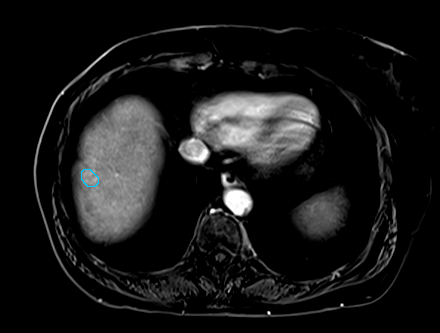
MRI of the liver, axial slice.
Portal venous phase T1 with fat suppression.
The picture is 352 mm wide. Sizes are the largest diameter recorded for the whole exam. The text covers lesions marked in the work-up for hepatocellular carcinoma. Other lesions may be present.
Reading: There is a 14 mm segment 7 observation. It has nearly the same signal as the liver in the portal venous phase and has an enhancing capsule. Washout in the portal venous phase was recorded for this lesion and is subtle at most on this image.
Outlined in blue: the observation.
Conclusion: On the whole exam it was read as LR-5, definitely HCC. HCC by imaging criteria.